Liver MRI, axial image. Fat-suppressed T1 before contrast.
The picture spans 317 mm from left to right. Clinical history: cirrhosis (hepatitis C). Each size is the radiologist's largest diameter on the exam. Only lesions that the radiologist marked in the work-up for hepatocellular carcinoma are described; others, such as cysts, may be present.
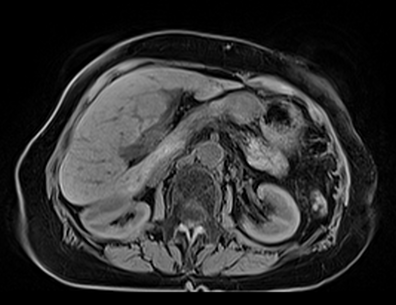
Reading: There is a 32 mm mass in the liver. It is visible on pre-contrast T1.
Summary: Reading of the full exam: LI-RADS LR-5. Biopsy showed moderately differentiated hepatocellular carcinoma.